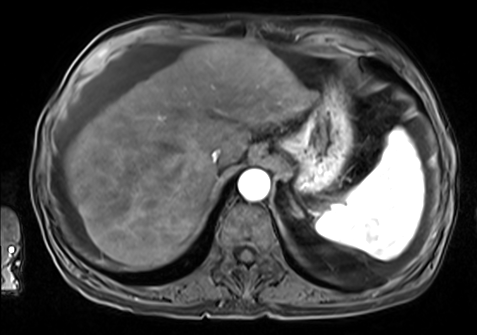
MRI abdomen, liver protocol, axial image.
Fat-suppressed T1, arterial phase.
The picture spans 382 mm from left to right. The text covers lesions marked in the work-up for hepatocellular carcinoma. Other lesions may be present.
This patient had no HCC. The liver is cirrhotic.